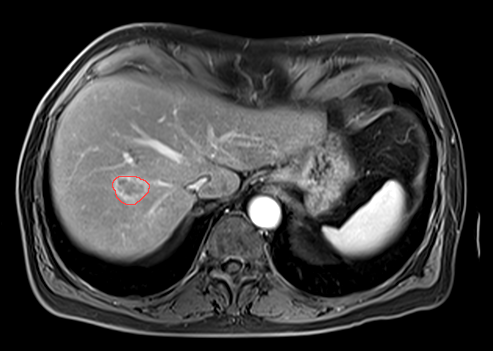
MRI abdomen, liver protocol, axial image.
Fat-suppressed T1, portal venous phase.
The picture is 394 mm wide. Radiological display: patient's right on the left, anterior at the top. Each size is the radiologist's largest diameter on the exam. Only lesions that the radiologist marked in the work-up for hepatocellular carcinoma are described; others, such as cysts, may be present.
A 3.0 cm lesion in segment VII is seen. It is partly darker than the liver in the portal venous phase (subtle washout) and is bordered by an enhancing capsule.
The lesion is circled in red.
On the whole exam it was read as LI-RADS LR-5. Biopsy showed poorly differentiated hepatocellular carcinoma.